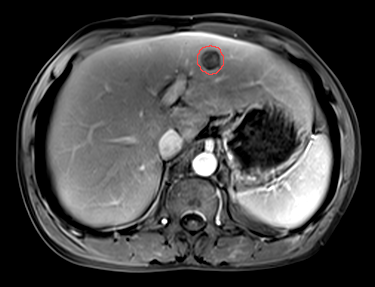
Liver MRI, transverse image.
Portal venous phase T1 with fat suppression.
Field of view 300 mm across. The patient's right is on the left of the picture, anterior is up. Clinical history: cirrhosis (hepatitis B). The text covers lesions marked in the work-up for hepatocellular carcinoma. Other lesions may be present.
Reading: An 18 mm segment II lesion is seen. It is darker than the liver in the portal venous phase (washout). The radiologist also recorded an enhancing capsule in the portal venous phase.
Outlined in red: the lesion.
Conclusion: On the whole exam it was read as LR-5 (definitely HCC). HCC by imaging criteria.